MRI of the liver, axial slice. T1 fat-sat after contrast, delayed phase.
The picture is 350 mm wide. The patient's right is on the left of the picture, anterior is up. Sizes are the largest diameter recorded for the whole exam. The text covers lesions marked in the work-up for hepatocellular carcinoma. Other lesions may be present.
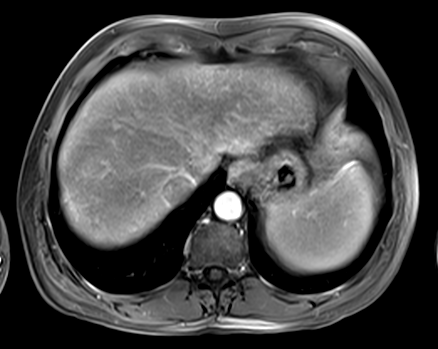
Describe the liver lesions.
32 mm observation in segment 7. It shows subtle washout in the delayed phase and is bordered by an enhancing capsule.
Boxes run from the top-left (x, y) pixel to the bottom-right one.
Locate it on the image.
The observation lies within (163, 175) to (195, 205).
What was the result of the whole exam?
Reading of the full exam: LI-RADS category LR-5 (definitely HCC). Biopsy: moderately differentiated hepatocellular carcinoma.